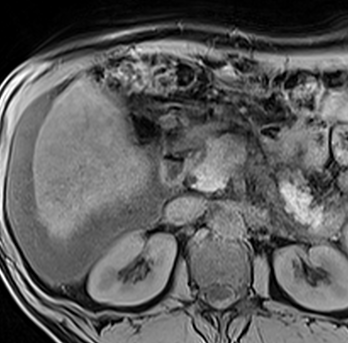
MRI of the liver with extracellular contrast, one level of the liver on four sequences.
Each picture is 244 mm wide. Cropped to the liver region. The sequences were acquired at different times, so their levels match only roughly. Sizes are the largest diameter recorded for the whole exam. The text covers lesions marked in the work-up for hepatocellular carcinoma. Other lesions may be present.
Image 1: Pre-contrast T1 with fat suppression. A lesion of 18 mm in segment V is mildly hyperintense on pre-contrast T1.
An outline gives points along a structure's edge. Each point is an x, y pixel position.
The outline of the lesion runs through (105, 135) (110, 137) (110, 142) (108, 144) (101, 142) (101, 139).
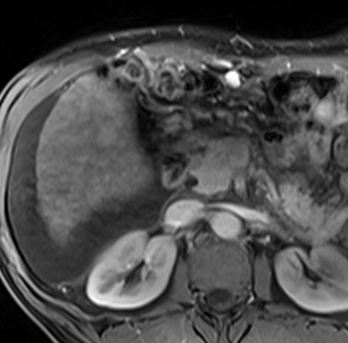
Image 2: Arterial phase T1 with fat suppression. The lesion is brighter than the liver in the arterial phase. Outline of the lesion: (107, 127) (112, 128) (116, 132) (116, 137) (112, 143) (108, 145) (100, 145) (99, 138) (102, 129).
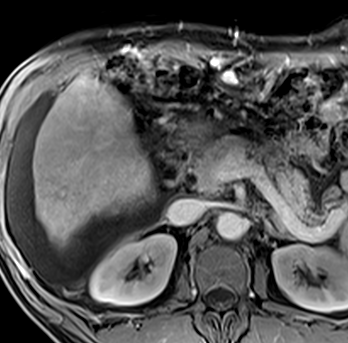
Image 3: Fat-suppressed T1, portal venous phase. The lesion is about isointense to the liver in the portal venous phase. Outline of the lesion: (98, 133) (106, 133) (110, 137) (109, 144) (102, 148) (97, 148) (94, 145) (94, 136).
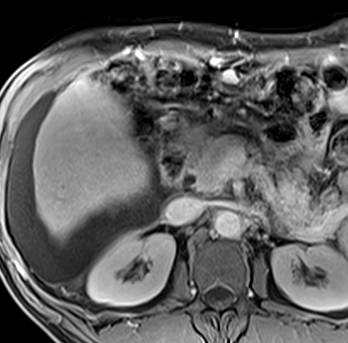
Image 4: Fat-suppressed T1, delayed phase. The lesion shows washout in the delayed phase. The outline of the lesion runs through (105, 128) (110, 128) (114, 132) (114, 137) (112, 139) (103, 139) (103, 130).
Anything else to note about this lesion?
An enhancing capsule was recorded for this lesion. These views pass off its widest part.
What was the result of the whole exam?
18 mm segment V lesion. Major features: arterial phase hyperenhancement, washout and an enhancing capsule. LI-RADS LR-5. Diagnosed as hepatocellular carcinoma on imaging.